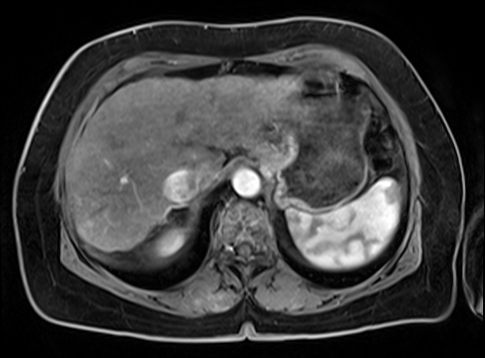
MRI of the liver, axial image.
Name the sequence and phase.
Fat-suppressed T1, arterial phase.
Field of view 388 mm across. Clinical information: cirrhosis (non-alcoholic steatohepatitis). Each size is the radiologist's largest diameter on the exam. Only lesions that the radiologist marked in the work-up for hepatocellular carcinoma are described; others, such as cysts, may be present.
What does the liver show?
A 16 mm lesion in segment IV is seen. It is brighter than the liver in the arterial phase.
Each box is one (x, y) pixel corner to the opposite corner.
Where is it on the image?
Position of the lesion: (179, 121) to (192, 137).